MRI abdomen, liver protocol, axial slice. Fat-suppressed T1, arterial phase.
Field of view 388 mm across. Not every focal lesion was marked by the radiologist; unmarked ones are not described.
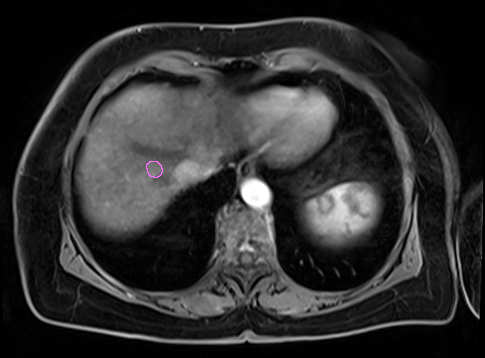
- Findings: There is a 13 mm segment 8 nodule. It shows arterial phase hyperenhancement.
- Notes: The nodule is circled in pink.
- Impression: On the whole exam it was read as LI-RADS LR-3. The radiologist's working diagnosis was a dysplastic nodule.